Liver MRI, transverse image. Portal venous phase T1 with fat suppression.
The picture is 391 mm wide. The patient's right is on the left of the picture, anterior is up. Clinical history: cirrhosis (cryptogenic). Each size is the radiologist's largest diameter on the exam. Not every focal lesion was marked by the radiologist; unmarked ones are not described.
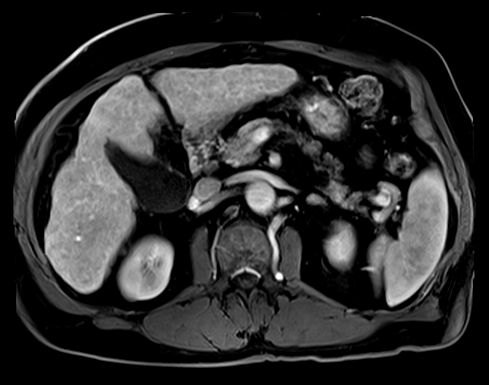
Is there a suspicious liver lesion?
There is a 45 mm segment 4 lesion. It has nearly the same signal as the liver in the portal venous phase. The radiologist also recorded washout in the portal venous phase, which is at most subtle on this image.
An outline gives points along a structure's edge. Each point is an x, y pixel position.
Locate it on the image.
The outline of the lesion runs through 120,102 123,102 138,117 140,128 138,132 132,135 113,134 104,123 96,120 93,115 95,111 101,106 114,106.
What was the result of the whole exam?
With all sequences, the radiologist's category is LI-RADS category LR-5 (definitely HCC). Diagnosed as hepatocellular carcinoma on imaging.